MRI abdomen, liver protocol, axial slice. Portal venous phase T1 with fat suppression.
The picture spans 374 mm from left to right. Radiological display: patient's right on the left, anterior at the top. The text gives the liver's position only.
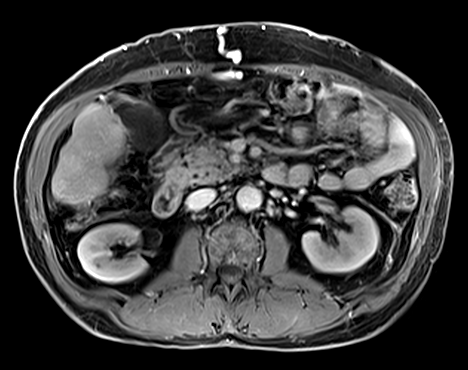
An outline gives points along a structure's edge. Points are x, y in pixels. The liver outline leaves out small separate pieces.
The outline of the liver runs through 92,106 105,108 111,118 120,127 123,135 123,150 110,167 108,180 100,191 81,202 63,200 57,197 54,191 54,178 59,169 60,156 66,145 74,136 77,121.